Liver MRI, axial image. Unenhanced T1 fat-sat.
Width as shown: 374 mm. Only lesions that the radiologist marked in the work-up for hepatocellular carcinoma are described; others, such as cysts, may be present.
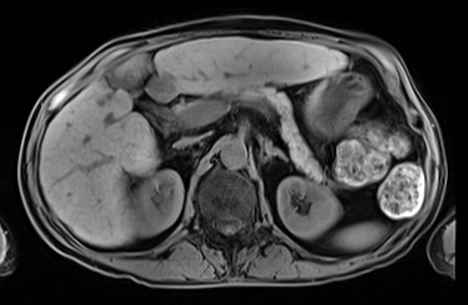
Description: There is a lesion of 26 mm in segment 3. It has low signal on pre-contrast T1.
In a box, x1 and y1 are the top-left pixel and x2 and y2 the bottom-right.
Position of the lesion: x1=145 y1=78 x2=177 y2=108.
Conclusion: On the whole exam it was read as LI-RADS category LR-5 (definitely HCC). Biopsy showed poorly differentiated hepatocellular carcinoma.